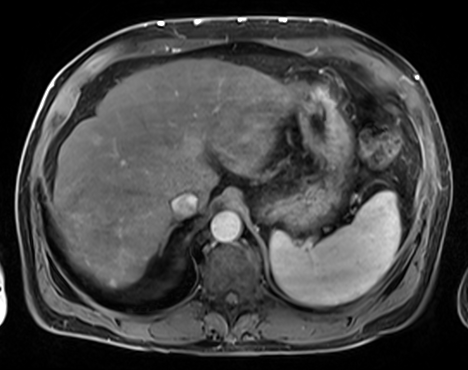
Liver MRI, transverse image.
Fat-suppressed T1, arterial phase.
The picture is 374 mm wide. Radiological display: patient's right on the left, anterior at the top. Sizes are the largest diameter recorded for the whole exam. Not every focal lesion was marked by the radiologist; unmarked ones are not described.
- Findings: A 12 mm segment 8 observation is seen. It is brighter than the liver in the arterial phase.
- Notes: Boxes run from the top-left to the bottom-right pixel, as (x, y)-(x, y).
- Position: Bounding box of the observation: (92, 135)-(101, 143).
- Impression: On the whole exam it was read as LR-2, probably benign. Recorded as a hemangioma.